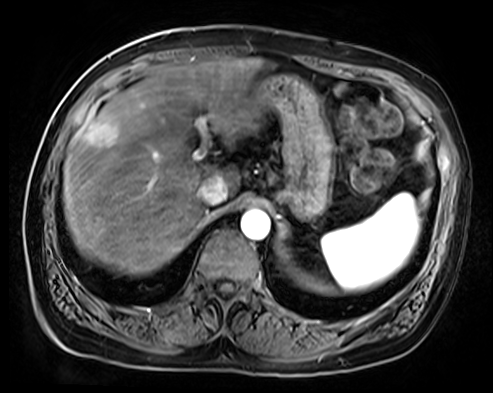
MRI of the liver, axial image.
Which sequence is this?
Fat-suppressed T1, arterial phase.
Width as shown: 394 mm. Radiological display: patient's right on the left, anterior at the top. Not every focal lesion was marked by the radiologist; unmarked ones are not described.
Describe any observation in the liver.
A lesion of 35 mm in segment VIII is seen. It shows arterial phase hyperenhancement.
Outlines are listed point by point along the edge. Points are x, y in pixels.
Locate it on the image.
Outline of the lesion: 102,112 113,112 117,116 117,139 114,142 114,145 111,146 91,145 82,139 82,136 87,133 87,127.